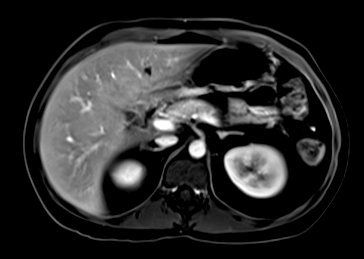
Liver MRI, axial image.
Fat-suppressed T1, portal venous phase.
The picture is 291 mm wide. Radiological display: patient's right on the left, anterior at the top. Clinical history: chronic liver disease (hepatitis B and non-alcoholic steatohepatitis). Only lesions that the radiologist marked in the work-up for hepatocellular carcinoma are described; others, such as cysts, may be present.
No hepatocellular carcinoma was diagnosed in this patient.